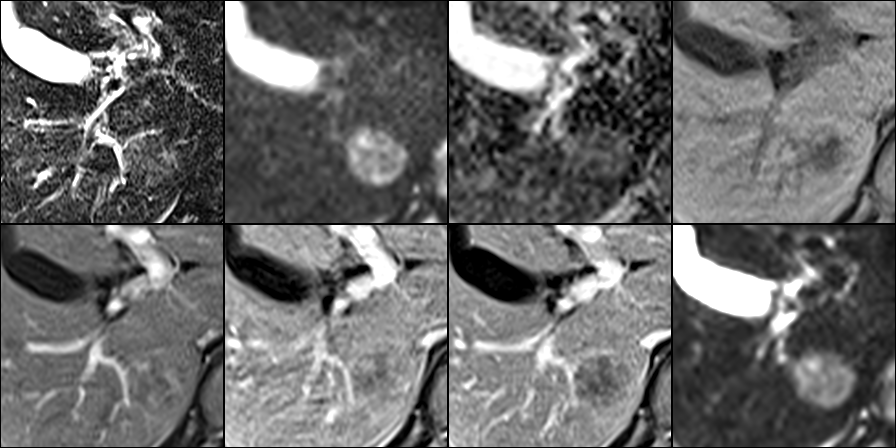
Hepatic MRI with gadolinium, a panel of eight enlarged axial views of the same region.
Top row, left to right: fat-suppressed T2; high-b DWI; ADC map; pre-contrast T1. Bottom row: arterial phase; portal venous phase; delayed phase; low-b DWI.
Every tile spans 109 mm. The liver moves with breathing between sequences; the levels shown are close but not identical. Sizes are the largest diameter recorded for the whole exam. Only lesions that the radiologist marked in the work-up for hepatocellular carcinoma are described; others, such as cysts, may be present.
This image shows a 35 mm segment VII observation. It has a higher ADC than the liver. It is hypointense on pre-contrast T1. It is hyperenhancing in the arterial phase. It shows washout in the portal venous phase. It shows washout in the delayed phase. An enhancing capsule was recorded for this lesion.
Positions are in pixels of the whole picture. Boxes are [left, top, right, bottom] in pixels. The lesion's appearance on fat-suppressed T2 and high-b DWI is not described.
On the arterial phase tile, the observation lies within [124, 356, 183, 411]. Also recorded: fat in the lesion. LI-RADS LR-5. Biopsy: well differentiated hepatocellular carcinoma.